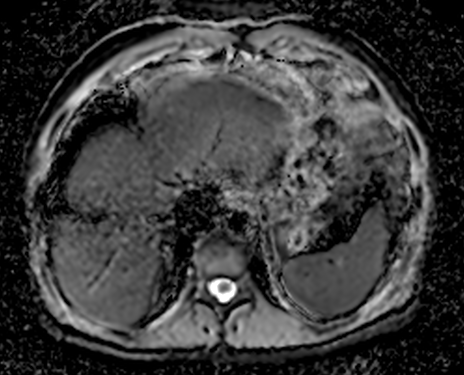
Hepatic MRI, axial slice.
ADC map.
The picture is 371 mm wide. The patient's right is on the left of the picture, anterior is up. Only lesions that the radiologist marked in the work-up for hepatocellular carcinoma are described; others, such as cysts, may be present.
Conclusion: No hepatocellular carcinoma was diagnosed in this patient. Known cirrhosis.